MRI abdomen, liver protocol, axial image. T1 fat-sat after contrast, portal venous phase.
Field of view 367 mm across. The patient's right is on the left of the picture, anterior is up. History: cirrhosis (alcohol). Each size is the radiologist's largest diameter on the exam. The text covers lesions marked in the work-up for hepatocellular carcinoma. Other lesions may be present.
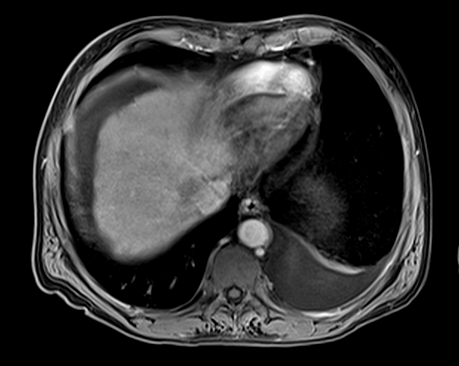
- Findings: A 28 mm segment 8 lesion is seen. It is darker than the liver in the portal venous phase. It is cut away from its widest part here. The radiologist also recorded an enhancing capsule in the portal venous phase.
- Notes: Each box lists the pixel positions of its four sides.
- Position: The lesion lies within left=179, top=179, right=196, bottom=197. Box from a second reader's outline: left=178, top=179, right=197, bottom=199.
- Impression: On the whole exam it was read as LI-RADS LR-5. Biopsy: hepatocellular carcinoma.